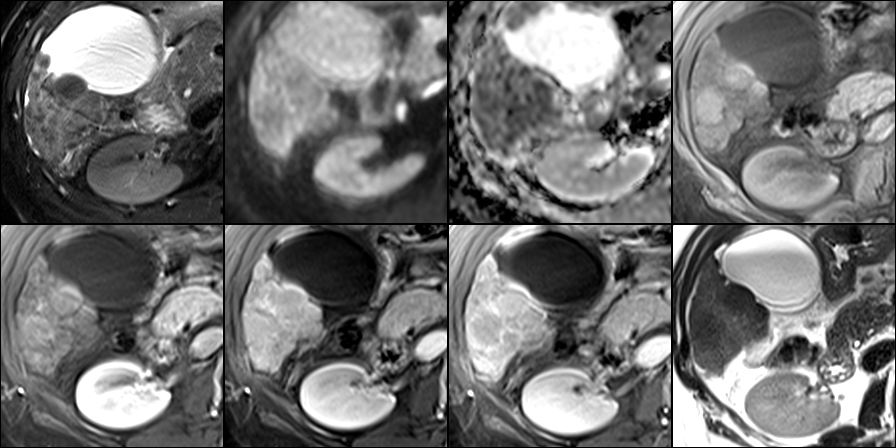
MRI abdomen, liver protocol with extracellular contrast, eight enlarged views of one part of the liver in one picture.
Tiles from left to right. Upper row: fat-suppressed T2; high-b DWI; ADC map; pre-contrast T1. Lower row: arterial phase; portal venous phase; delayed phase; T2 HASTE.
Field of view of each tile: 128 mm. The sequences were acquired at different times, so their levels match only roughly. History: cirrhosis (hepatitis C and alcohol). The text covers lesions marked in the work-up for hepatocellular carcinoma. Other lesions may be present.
A 1.8 cm observation in segment VI is seen. It is hyperintense on pre-contrast T1. It is brighter than the liver in the arterial phase. It has nearly the same signal as the liver in the delayed phase and has no enhancing capsule. It has no correlate on high b-value diffusion or in the portal venous phase. The radiologist also recorded washout in the delayed phase, which is at most subtle on these views.
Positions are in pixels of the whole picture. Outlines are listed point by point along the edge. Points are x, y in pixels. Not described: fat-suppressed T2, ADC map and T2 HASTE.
Outline of the 18 mm observation in segment VI on the arterial phase tile: 67,286 77,290 81,296 81,303 73,313 63,313 54,304 56,293. LR-5, definitely HCC. HCC by imaging criteria. Another marked finding is an observation of 2.1 cm in segment VI (LR-5, HCC by imaging).